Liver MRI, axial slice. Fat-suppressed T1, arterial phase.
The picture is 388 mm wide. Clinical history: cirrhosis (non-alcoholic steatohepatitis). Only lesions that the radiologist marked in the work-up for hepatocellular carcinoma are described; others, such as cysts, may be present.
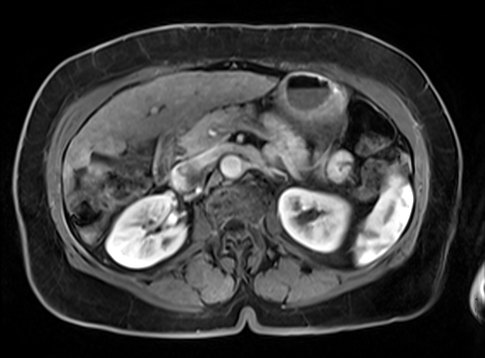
Findings: This image shows a 30 mm segment 5 mass. It is darker than the liver in the arterial phase. It is cut away from its widest part here. The radiologist also recorded arterial phase hyperenhancement, which is hard to see on this image.
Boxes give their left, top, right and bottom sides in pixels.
The mass lies within left=81, top=166, right=105, bottom=187.
IMPRESSION: Reading of the full exam: LR-5, definitely HCC. Tissue diagnosis: well differentiated HCC.